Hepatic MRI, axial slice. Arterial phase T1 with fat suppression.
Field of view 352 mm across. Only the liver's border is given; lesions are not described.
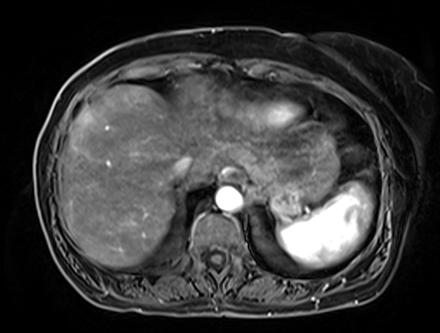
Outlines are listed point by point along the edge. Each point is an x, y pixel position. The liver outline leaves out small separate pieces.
Liver outline: 119,91 144,91 162,102 173,101 184,93 200,98 229,122 225,129 226,134 231,139 257,144 266,148 304,148 316,144 326,138 334,150 332,173 325,183 317,187 312,187 298,182 276,170 252,149 230,148 222,151 217,156 212,166 212,171 203,182 194,183 193,174 198,166 199,157 195,153 179,155 172,160 166,169 168,183 172,191 169,214 164,229 152,246 139,259 132,262 110,261 96,256 78,247 76,241 69,233 64,223 64,159 72,139 72,134 86,113 108,94.